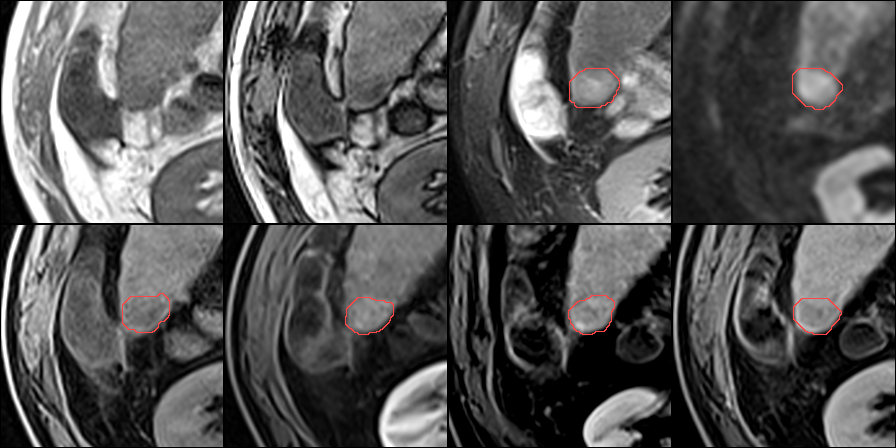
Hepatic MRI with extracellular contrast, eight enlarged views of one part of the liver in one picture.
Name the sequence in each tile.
Tiles from left to right. Upper row: in-phase T1; opposed-phase T1; fat-suppressed T2; high-b DWI. Lower row: pre-contrast T1; arterial phase; portal venous phase; delayed phase.
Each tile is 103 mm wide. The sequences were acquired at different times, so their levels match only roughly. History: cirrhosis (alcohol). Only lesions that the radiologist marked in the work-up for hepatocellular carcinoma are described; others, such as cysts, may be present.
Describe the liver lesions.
There is a 23 mm segment VI observation. It has high signal on T2. It has high signal on high b-value diffusion. It is hypointense on pre-contrast T1. It enhances more than the liver in the arterial phase. It is partly darker than the liver in the portal venous phase (subtle washout) and has an enhancing capsule. It washes out in the delayed phase.
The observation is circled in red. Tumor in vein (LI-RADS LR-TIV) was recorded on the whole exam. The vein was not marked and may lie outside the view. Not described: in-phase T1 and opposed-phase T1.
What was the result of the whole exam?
Observation of 23 mm in segment VI. Recorded diagnosis: HCC.